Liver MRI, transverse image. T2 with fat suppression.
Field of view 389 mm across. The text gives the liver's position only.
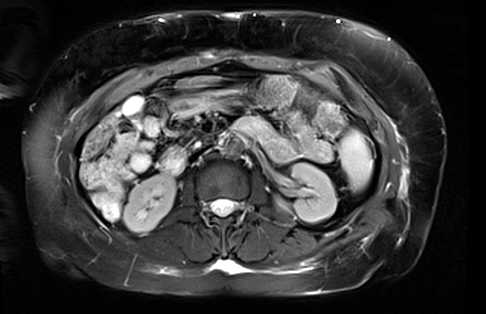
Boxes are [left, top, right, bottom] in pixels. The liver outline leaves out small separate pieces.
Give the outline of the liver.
The liver lies within [84, 110, 117, 157]. Another part of it: [177, 77, 218, 86].